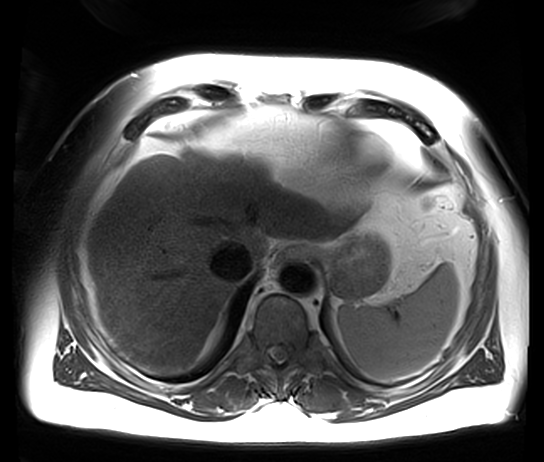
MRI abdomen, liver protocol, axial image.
T2 with incomplete fat suppression.
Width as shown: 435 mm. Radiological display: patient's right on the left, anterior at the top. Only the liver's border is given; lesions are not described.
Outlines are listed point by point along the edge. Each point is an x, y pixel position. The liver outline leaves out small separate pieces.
The liver's border passes through 249,146 276,148 278,150 278,164 275,171 286,182 296,187 318,193 330,193 357,185 375,185 374,194 357,211 352,221 330,236 318,234 315,236 296,236 276,233 268,236 252,255 246,236 225,232 209,251 209,263 215,269 231,269 231,279 223,291 221,306 202,339 202,344 177,357 172,365 145,364 136,360 119,346 108,329 94,296 89,276 89,234 96,221 99,209 113,197 121,179 131,167 148,153 154,151 170,153 182,148 220,150 222,148 246,148.